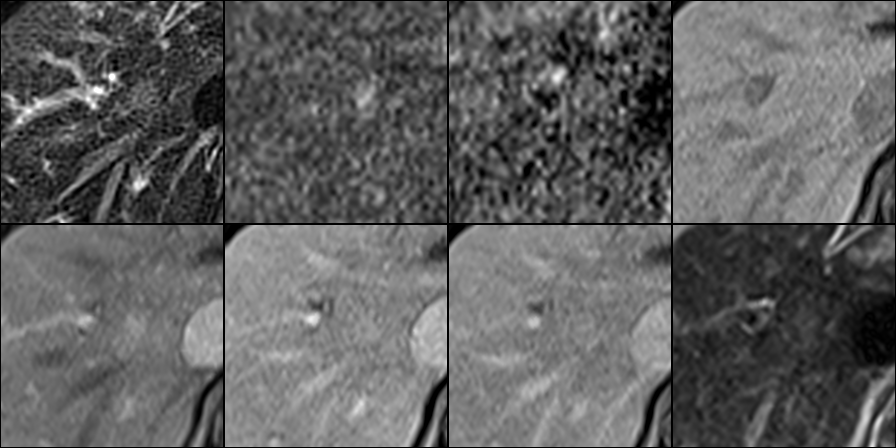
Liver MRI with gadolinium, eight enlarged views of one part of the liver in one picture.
Tiles from left to right. Upper row: fat-suppressed T2; high-b DWI; ADC map; pre-contrast T1. Lower row: arterial phase; portal venous phase; delayed phase; T2 HASTE.
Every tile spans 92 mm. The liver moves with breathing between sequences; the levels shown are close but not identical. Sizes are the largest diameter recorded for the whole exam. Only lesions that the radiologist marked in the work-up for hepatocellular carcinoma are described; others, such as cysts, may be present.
Reading: This image shows a 21 mm segment 6 observation. It is slightly brighter than the liver on T2. It is hyperenhancing in the arterial phase. It is about isointense to the liver in the portal venous phase. It has nearly the same signal as the liver in the delayed phase. It has no correlate on pre-contrast T1. An enhancing capsule in the delayed phase was recorded for this lesion. Washout was recorded for this lesion and is subtle at most on these views.
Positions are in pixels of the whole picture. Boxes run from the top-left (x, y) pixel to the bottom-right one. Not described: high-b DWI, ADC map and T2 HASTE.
On the fat-suppressed T2 tile, the observation lies within (133, 83) to (152, 108).
Impression: Observation of 21 mm in segment 6. LI-RADS LR-5. Tissue diagnosis: well differentiated HCC.